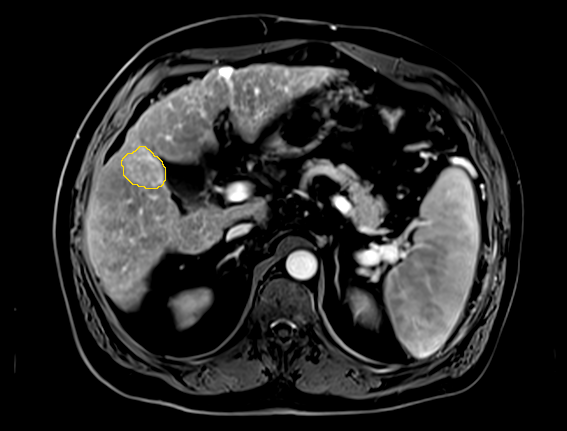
Hepatic MRI, axial image.
Fat-suppressed T1, portal venous phase.
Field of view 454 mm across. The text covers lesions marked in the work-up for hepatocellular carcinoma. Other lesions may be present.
There is a 48 mm lesion in segment 5. It is brighter than the liver in the portal venous phase and has an enhancing capsule. It is cut away from its widest part here. The radiologist also recorded washout in the portal venous phase, which is hard to see on this image.
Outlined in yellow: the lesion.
On the whole exam it was read as LR-5, definitely HCC. Biopsy showed well differentiated hepatocellular carcinoma.